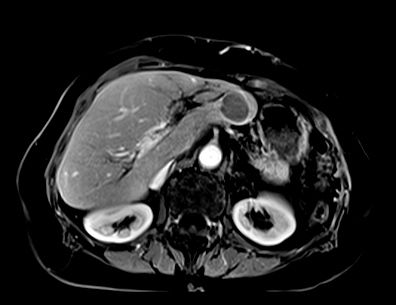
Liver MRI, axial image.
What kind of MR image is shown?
T1 fat-sat after contrast, portal venous phase.
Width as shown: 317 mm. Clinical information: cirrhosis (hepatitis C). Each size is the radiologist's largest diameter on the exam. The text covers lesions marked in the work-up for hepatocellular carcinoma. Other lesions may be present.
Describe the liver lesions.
This image shows a 32 mm lesion in the liver. It shows washout in the portal venous phase and is bordered by an enhancing capsule.
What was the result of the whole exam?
With all sequences, the radiologist's category is LR-5 (definitely HCC). Biopsy showed moderately differentiated hepatocellular carcinoma.